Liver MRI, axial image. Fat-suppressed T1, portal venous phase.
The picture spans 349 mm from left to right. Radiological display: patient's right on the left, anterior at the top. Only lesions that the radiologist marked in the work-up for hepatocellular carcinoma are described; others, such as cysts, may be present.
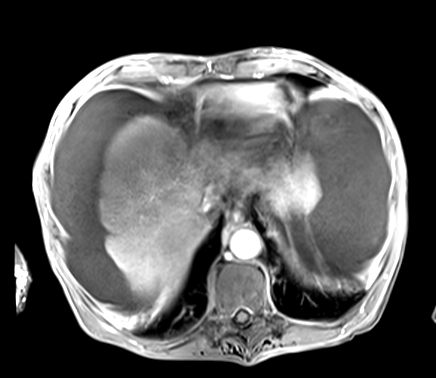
{"impression": "No hepatocellular carcinoma was diagnosed in this patient. Known cirrhosis."}